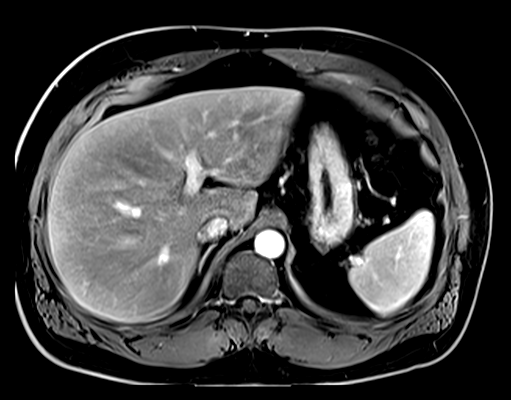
Hepatic MRI, axial image.
Fat-suppressed T1, portal venous phase.
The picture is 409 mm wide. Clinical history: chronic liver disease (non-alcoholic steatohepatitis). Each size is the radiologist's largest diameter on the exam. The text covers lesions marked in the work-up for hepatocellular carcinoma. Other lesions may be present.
Impression: This patient had no HCC.
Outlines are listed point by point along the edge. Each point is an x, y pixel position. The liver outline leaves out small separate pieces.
Liver outline: 226,90 289,90 297,94 295,106 284,131 278,153 267,175 261,181 254,186 240,186 217,175 207,165 198,147 187,148 181,159 181,175 176,191 176,205 178,207 189,207 212,190 250,191 256,195 250,217 240,225 232,226 230,221 222,215 212,214 195,229 194,236 198,251 194,264 181,289 163,307 144,315 114,317 103,314 82,303 68,284 57,262 52,243 54,195 65,163 76,143 107,121 157,107 184,96.